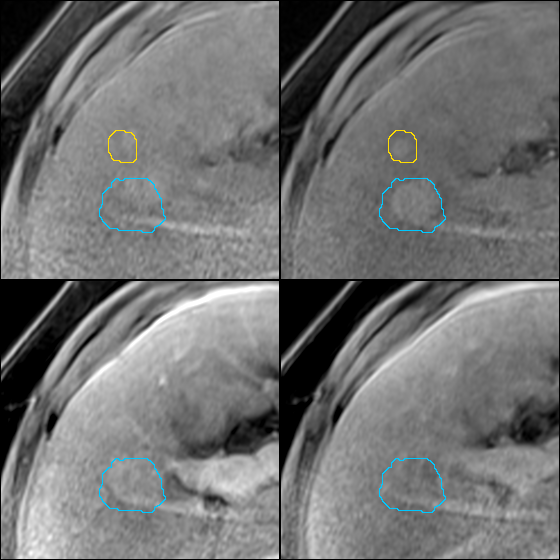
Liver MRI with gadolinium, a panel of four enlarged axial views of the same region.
Tiles from left to right. Upper row: pre-contrast T1; arterial phase. Lower row: portal venous phase; delayed phase.
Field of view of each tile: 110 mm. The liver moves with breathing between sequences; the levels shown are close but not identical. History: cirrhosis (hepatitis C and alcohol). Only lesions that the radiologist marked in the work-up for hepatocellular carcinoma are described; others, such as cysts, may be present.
Reading: There is a lesion in segment 5. It has nearly the same signal as the liver on pre-contrast T1. It enhances slightly more than the liver in the arterial phase. It cannot be told from the liver in the portal venous phase or in the delayed phase.
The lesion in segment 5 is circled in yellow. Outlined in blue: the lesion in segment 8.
Summary: Segment 5 lesion. Major LI-RADS features recorded: arterial phase hyperenhancement. LI-RADS category LR-3 (intermediate probability of malignancy). Recorded as a presumed dysplastic nodule; not diagnosed as HCC. Also in view: a lesion in segment 8 (LR-5, HCC by imaging).